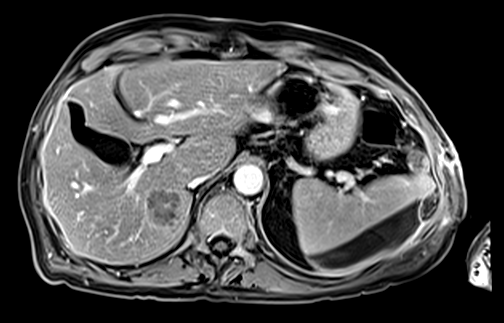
MRI of the liver, axial image.
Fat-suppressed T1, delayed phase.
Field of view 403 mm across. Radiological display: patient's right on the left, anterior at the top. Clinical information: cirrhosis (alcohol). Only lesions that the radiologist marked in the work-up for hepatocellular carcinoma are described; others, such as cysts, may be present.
Description: A lesion of 35 mm in segment 7 is seen. It washes out in the delayed phase. An enhancing capsule in the delayed phase was recorded for this lesion.
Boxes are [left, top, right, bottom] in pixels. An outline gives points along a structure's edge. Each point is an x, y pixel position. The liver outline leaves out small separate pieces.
Bounding box of the lesion: [140, 183, 184, 225].
Conclusion: Reading of the full exam: LR-5 (definitely HCC). Biopsy: well differentiated hepatocellular carcinoma.
The outline of the liver runs through 200,61 224,61 227,63 246,63 248,61 288,61 291,65 259,98 256,105 241,123 240,132 235,139 235,155 230,163 226,165 217,176 204,184 198,185 190,193 192,195 192,202 190,204 190,214 185,232 161,257 147,262 132,262 126,259 102,259 100,257 90,257 80,253 68,241 57,222 44,206 42,147 52,127 58,105 66,97 66,94 71,87 79,81 86,79 92,74 100,73 107,69 143,68 145,66 162,65 164,63 198,63.